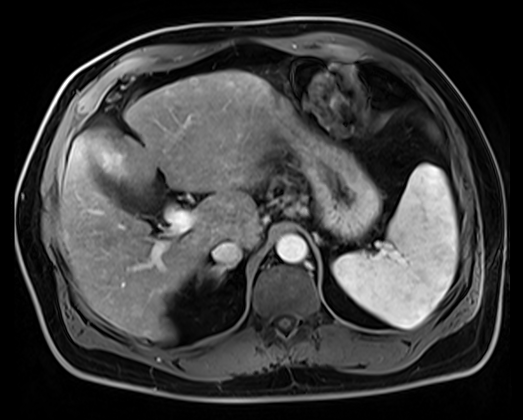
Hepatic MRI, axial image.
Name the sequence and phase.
Fat-suppressed T1, arterial phase.
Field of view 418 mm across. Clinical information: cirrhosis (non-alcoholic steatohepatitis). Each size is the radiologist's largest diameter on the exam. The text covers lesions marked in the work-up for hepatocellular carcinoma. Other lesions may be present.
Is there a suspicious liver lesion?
There is a 32 mm observation in segment IV. It enhances more than the liver in the arterial phase.